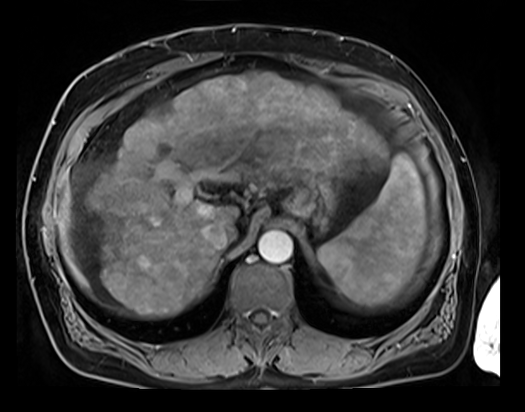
Hepatic MRI, axial slice.
Fat-suppressed T1, arterial phase.
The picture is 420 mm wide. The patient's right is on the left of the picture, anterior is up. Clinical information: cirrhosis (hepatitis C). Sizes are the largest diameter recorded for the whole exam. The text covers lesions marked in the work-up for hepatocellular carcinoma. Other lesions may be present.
- Impression: No hepatocellular carcinoma was diagnosed in this patient.